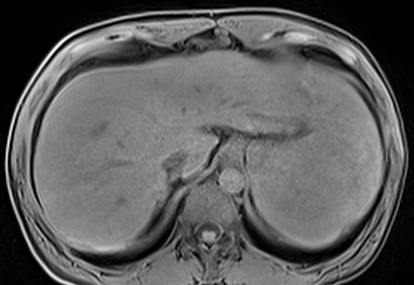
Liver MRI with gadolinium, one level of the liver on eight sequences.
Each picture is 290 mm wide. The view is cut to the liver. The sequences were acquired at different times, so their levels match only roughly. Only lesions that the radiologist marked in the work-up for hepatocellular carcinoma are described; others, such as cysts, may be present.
Image 1 of 8: Fat-suppressed T1 before contrast.
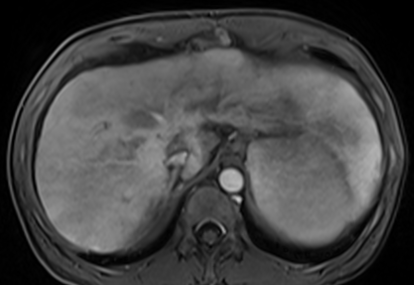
Image 2 of 8: First of three early post-contrast acquisitions.
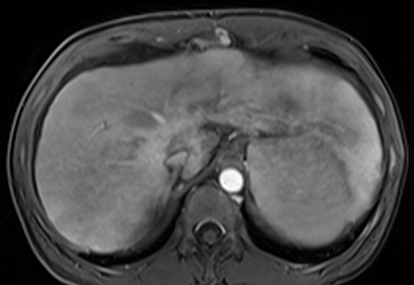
Image 3 of 8: Second of three early post-contrast acquisitions.
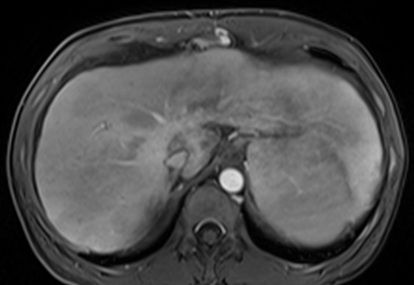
Image 4 of 8: Early after contrast, third of three in one breath-hold.
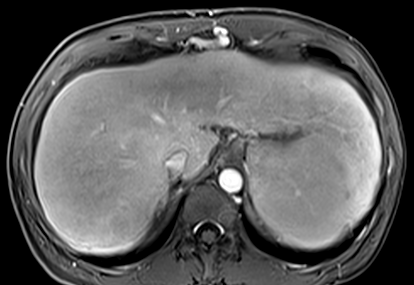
Image 5 of 8: T1 fat-sat after contrast, portal venous phase.
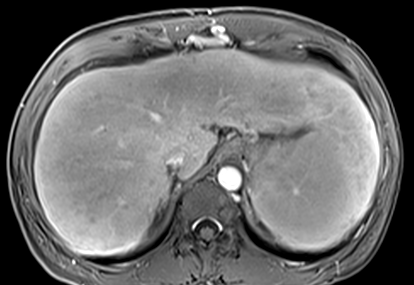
Image 6 of 8: Delayed phase T1 with fat suppression.
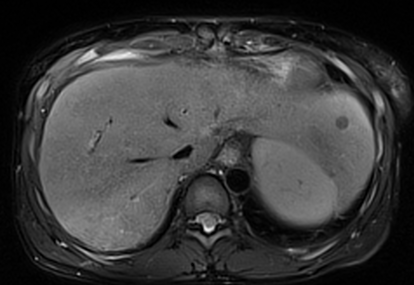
Image 7 of 8: Fat-suppressed T2.
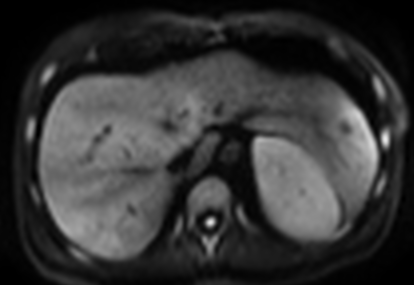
Image 8 of 8: Diffusion-weighted, high b-value (b = 800 s/mm²).
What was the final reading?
No hepatocellular carcinoma was diagnosed in this patient. The liver is cirrhotic.